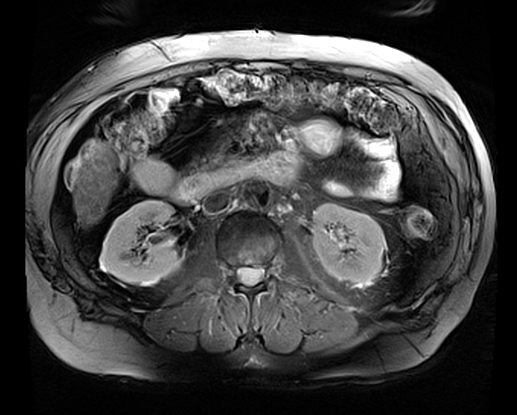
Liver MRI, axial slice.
Fat-suppressed T2.
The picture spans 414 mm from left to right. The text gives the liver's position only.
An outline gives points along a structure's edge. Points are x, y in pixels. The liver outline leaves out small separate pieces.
The liver's border passes through 100,149 108,151 113,158 116,177 114,179 114,186 105,198 102,212 96,218 91,220 77,212 76,187 83,166.